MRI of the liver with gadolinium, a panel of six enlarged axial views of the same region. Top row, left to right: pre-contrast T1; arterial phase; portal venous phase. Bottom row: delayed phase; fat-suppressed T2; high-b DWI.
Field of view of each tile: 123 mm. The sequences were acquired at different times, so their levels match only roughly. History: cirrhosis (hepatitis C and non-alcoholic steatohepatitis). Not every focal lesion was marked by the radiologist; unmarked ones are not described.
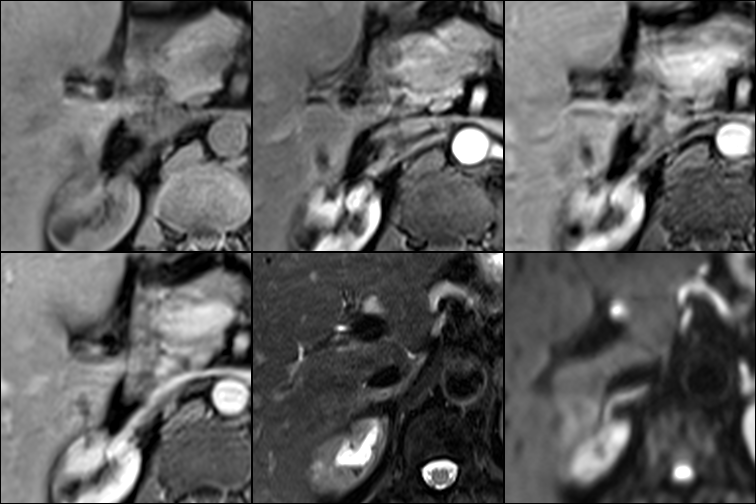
A 30 mm segment VII mass is seen. It is hypointense on pre-contrast T1. It is darker than the liver in the arterial phase. It is darker than the liver in the portal venous phase (washout). It is darker than the liver in the delayed phase (washout). It is about isointense to the liver on T2. It has high signal on high b-value diffusion. Arterial phase hyperenhancement was recorded for this lesion but is not obvious on these views. Further features on the exam: fat in the lesion. LR-5 (definitely HCC). Tissue diagnosis: well differentiated HCC.